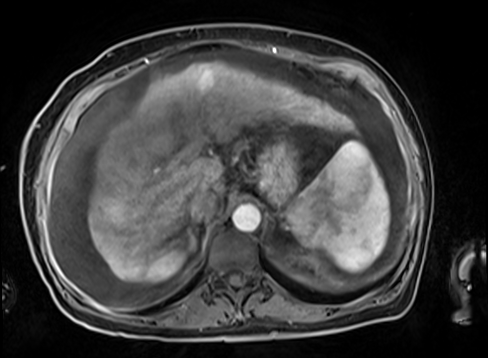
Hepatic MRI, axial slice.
Fat-suppressed T1, arterial phase.
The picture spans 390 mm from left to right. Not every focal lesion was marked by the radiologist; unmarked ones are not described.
15 mm observation in segment 6. It shows arterial phase hyperenhancement. An 18 mm segment 3 observation is seen. It shows arterial phase hyperenhancement.
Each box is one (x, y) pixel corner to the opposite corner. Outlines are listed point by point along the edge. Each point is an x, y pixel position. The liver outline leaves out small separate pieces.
The observation in segment 6 lies within (111, 207) to (123, 220). Bounding box of the observation in segment 3: (197, 70) to (213, 88).
The outline of the liver runs through 198,62 234,63 236,65 252,68 272,81 278,82 285,87 295,88 302,91 324,109 350,120 353,123 353,126 342,126 327,129 311,126 305,122 295,120 277,120 267,116 254,129 250,136 244,140 223,144 221,152 228,169 228,194 215,213 198,224 196,252 193,271 190,277 186,281 182,281 178,284 168,284 156,287 136,284 126,278 105,257 97,247 92,236 92,169 97,153 100,151 105,140 116,125 129,112 132,106 151,87 170,77 178,69.